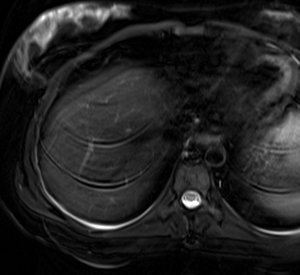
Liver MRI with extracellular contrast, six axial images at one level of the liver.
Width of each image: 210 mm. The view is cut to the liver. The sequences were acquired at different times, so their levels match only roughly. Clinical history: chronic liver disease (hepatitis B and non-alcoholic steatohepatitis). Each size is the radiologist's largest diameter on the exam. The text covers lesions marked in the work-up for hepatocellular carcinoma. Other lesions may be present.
1. T2 with fat suppression.
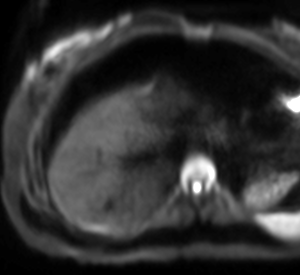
2. Diffusion-weighted, high b-value (b = 600).
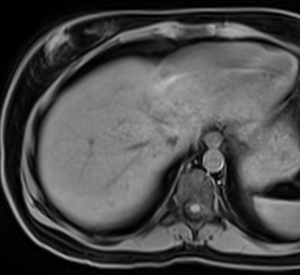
3. Fat-suppressed T1 before contrast.
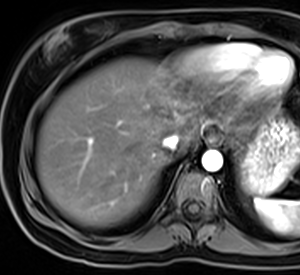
4. Fat-suppressed T1, arterial phase.
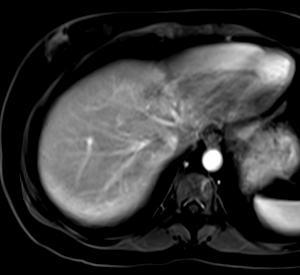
5. Fat-suppressed T1, portal venous phase.
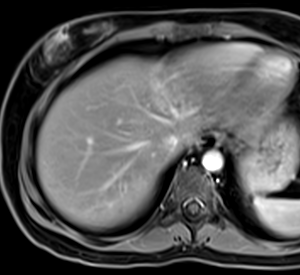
6. Delayed phase T1 with fat suppression.
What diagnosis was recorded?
This patient had no HCC.